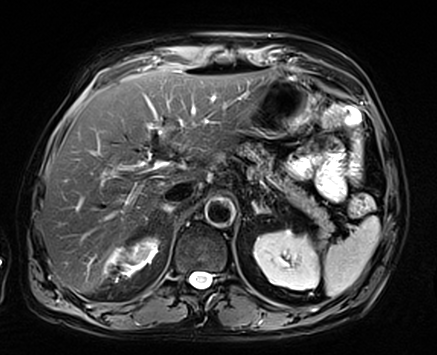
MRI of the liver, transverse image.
T2 with fat suppression.
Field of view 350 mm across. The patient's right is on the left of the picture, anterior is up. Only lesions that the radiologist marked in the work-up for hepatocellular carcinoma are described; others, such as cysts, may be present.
- Impression: No hepatocellular carcinoma was diagnosed in this patient. No cirrhosis was recorded.
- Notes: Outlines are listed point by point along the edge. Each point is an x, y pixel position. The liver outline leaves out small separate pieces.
The outline of the liver runs through 266,71 271,74 257,95 251,111 236,135 214,157 206,159 196,157 190,152 171,144 161,128 157,126 151,128 147,137 146,149 140,159 135,164 126,167 121,174 126,182 132,185 140,185 158,176 193,173 195,171 200,171 204,176 199,180 182,178 167,187 158,199 141,214 126,240 106,256 102,264 102,274 91,286 82,288 57,269 43,235 42,214 54,181 61,149 68,136 98,98 115,89 154,75 201,78 203,80 231,80 257,75.